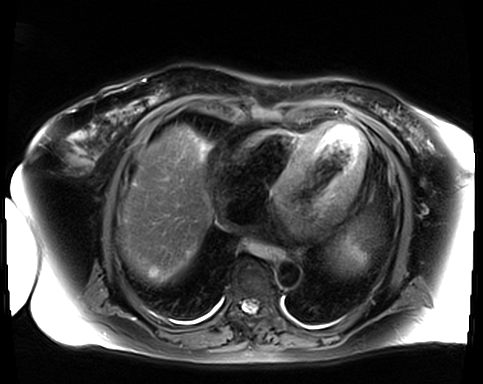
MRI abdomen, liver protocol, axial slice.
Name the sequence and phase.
T2 with fat suppression.
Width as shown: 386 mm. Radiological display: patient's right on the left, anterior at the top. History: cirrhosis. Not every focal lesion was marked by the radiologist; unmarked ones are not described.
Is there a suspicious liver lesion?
This image shows a lesion of 12 mm in segment 7. It is hyperintense on T2.
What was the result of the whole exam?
Reading of the full exam: LR-4 (probably HCC). Recorded as a presumed dysplastic nodule; not diagnosed as HCC.